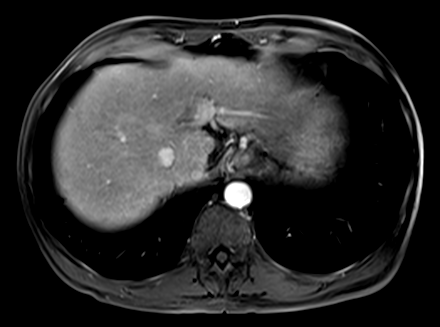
MRI abdomen, liver protocol, axial slice.
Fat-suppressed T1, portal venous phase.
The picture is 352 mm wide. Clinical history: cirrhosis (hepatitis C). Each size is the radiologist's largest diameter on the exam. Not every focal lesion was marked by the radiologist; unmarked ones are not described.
- Findings: This image shows a 17 mm segment I observation. It stays brighter than the liver in the portal venous phase (no washout). It is cut away from its widest part here.
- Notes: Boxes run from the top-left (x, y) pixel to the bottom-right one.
- Position: Position of the observation: (192, 171) to (200, 180).
- Impression: With all sequences, the radiologist's category is LI-RADS category LR-5 (definitely HCC). Diagnosed as hepatocellular carcinoma on imaging.